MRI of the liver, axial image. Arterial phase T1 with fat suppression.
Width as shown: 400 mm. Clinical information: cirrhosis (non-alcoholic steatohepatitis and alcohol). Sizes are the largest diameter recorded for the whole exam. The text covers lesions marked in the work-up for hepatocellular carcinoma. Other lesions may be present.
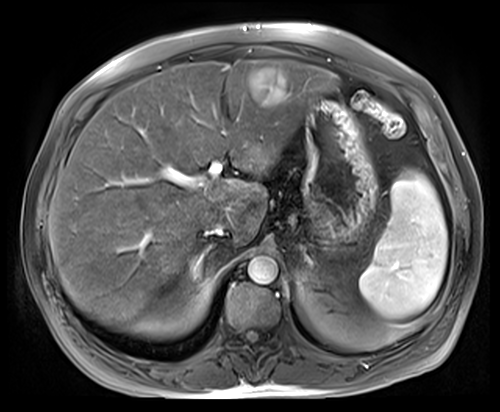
Description: 42 mm observation in segment III. It is hyperenhancing in the arterial phase.
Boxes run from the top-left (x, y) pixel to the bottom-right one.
The observation lies within (249, 68) to (286, 104).
Impression: With all sequences, the radiologist's category is LI-RADS category LR-5 (definitely HCC). HCC by imaging criteria.